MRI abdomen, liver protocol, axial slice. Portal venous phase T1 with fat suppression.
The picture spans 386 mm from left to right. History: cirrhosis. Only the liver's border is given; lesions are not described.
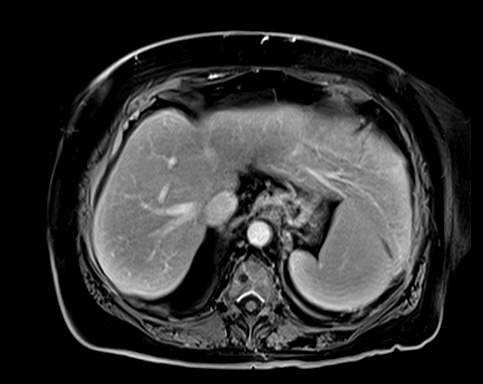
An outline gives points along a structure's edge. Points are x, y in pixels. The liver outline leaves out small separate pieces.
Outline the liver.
Liver outline: 267,111 300,111 304,117 347,121 349,122 347,132 352,138 371,135 392,153 404,178 408,202 408,245 402,260 397,261 379,222 359,202 342,193 325,193 322,195 302,181 278,172 258,169 250,164 239,168 235,172 233,175 235,182 232,187 218,187 208,193 202,200 197,212 202,224 199,236 176,281 159,291 126,290 118,285 100,257 96,236 96,221 106,188 136,132 151,120 166,114 178,114 188,125 204,127 212,119 218,117 241,116.